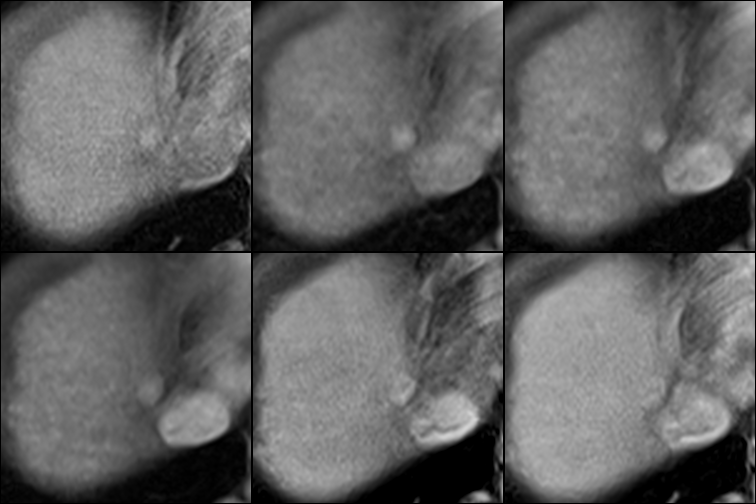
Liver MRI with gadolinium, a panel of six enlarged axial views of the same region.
Top row, left to right: pre-contrast T1; first of three arterial acquisitions; arterial phase, second of three in one breath-hold. Bottom row: arterial phase, third of three in one breath-hold; portal venous phase; delayed phase.
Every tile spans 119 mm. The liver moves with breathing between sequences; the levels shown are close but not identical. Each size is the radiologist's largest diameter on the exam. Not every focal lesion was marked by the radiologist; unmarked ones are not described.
There is a nodule of 1.6 cm in segment VIII. It has high signal on pre-contrast T1. It is hyperintense in the arterial phase. It is brighter than the liver in the portal venous phase. It has nearly the same signal as the liver in the delayed phase and is bordered by an enhancing capsule. Washout was recorded for this lesion and is subtle at most on these views.
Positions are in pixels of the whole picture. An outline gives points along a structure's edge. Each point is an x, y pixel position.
On the delayed phase tile, the outline of the nodule runs through 653,377 660,377 663,380 663,391 658,399 645,401 642,398 642,390. Major LI-RADS features recorded: arterial phase hyperenhancement, washout and an enhancing capsule. LI-RADS LR-5. HCC by imaging criteria.